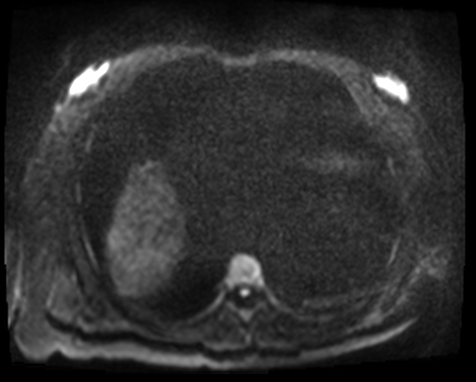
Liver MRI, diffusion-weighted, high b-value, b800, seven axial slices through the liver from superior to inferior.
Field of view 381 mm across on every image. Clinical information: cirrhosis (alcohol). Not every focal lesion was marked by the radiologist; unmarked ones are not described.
(1/7)
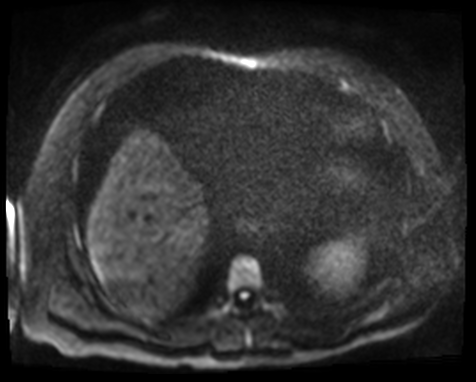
(2/7)
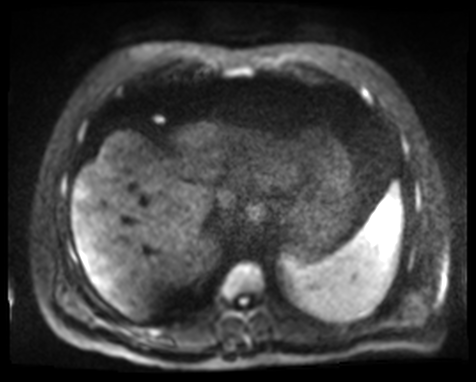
(3/7) A 1.5 cm lesion in segment 8 is brighter than the liver on high b-value diffusion.
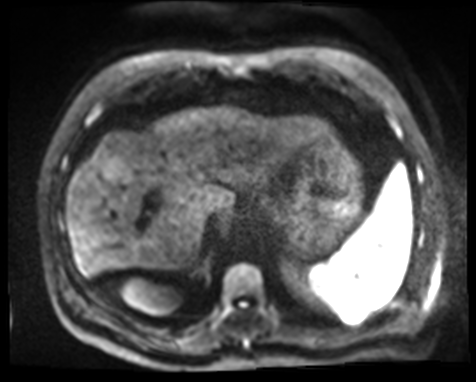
(4/7) A 2.8 cm segment 8 lesion is hyperintense on high b-value diffusion.
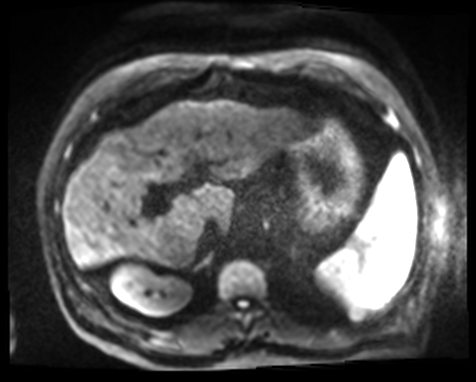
(5/7)
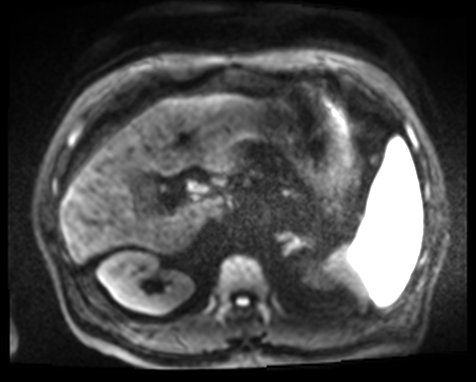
(6/7)
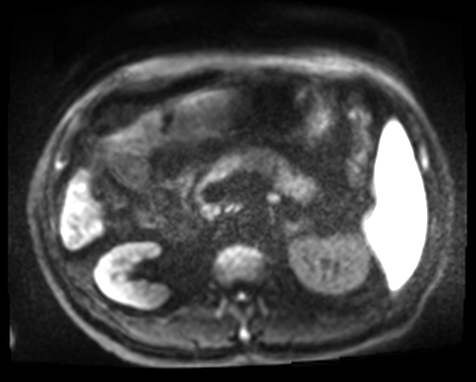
(7/7)
Description: The lesion of 1.3 cm in segment 7 has no correlate on high b-value diffusion.
IMPRESSION: Three lesions marked on this exam: lesion of 2.8 cm in segment 8, LR-5, HCC by imaging; lesion of 1.3 cm in segment 7, LR-2, hemangioma; 1.5 cm lesion in segment 8, LR-5, HCC by imaging. Multiple tumors, early stage by the Barcelona criteria. Background liver as recorded for the exam: mild cirrhotic distortion and varices as a sign of portal hypertension.